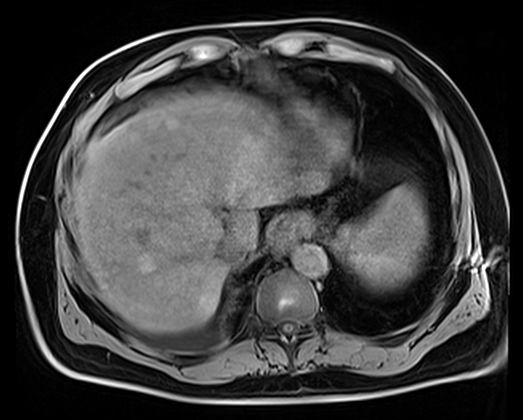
Liver MRI, axial image.
Pre-contrast T1 with fat suppression.
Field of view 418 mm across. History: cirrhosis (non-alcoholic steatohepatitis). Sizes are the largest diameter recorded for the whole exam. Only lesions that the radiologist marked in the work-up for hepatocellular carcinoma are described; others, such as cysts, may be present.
This image shows a segment II nodule. It can be seen on pre-contrast T1. It is cut away from its widest part here.
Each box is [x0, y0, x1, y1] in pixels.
Position of the nodule: [165, 117, 179, 129]. With all sequences, the radiologist's category is LI-RADS LR-4. Recorded as a presumed dysplastic nodule; not diagnosed as HCC.